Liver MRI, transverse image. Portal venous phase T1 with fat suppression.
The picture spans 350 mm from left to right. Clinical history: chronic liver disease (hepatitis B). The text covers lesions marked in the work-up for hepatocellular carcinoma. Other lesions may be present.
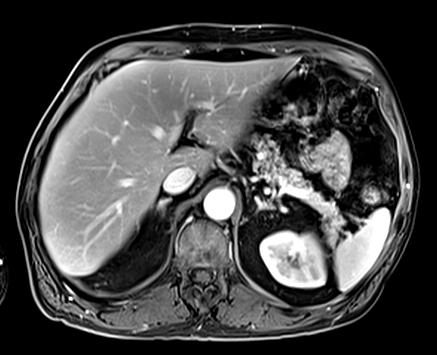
Conclusion: No hepatocellular carcinoma was diagnosed in this patient.
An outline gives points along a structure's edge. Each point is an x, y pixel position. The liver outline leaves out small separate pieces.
The outline of the liver runs through (280, 59) (295, 59) (282, 74) (280, 74) (261, 92) (251, 106) (245, 123) (239, 133) (231, 141) (221, 147) (209, 145) (202, 141) (196, 134) (195, 122) (197, 114) (194, 110) (187, 111) (180, 118) (168, 143) (168, 151) (172, 155) (184, 149) (208, 151) (211, 161) (204, 168) (200, 169) (192, 165) (182, 165) (168, 172) (160, 181) (153, 196) (147, 201) (131, 229) (98, 264) (81, 273) (75, 273) (60, 265) (51, 251) (47, 240) (43, 206) (41, 204) (43, 200) (44, 184) (50, 166) (50, 160) (56, 145) (69, 123) (83, 108) (97, 89) (126, 69) (141, 63) (206, 62) (218, 63) (220, 65) (235, 65) (237, 63) (268, 62) (270, 60).